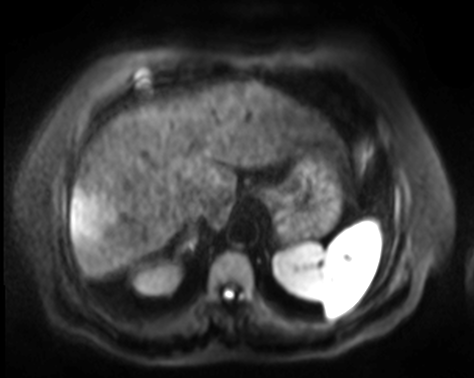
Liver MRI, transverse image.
DWI at high b-value (b = 600 s/mm²).
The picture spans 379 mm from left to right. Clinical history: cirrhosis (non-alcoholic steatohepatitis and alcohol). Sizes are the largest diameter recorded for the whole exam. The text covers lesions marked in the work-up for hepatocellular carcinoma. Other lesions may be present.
Reading: An observation of 6.3 cm in segments V, VI, VII and VIII is seen. It is hyperintense on high b-value diffusion. This slice passes off its center.
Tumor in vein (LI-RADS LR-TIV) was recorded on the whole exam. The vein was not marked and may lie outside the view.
Conclusion: Biopsy: hepatocellular carcinoma.